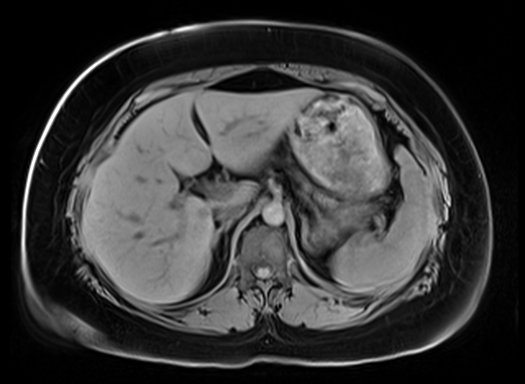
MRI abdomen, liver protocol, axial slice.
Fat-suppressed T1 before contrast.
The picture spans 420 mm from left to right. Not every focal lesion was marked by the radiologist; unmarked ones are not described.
Description: 1.4 cm segment 5 observation. It has low signal on pre-contrast T1. This slice passes off its center.
Conclusion: With all sequences, the radiologist's category is LI-RADS category LR-2 (probably benign). Final label: hemangioma.